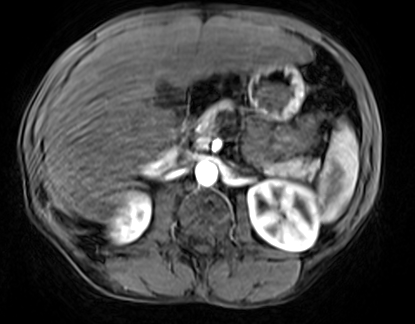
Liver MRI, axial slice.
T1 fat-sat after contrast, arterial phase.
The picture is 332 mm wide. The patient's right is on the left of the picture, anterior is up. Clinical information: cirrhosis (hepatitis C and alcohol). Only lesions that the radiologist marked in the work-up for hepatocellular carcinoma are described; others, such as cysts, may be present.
FINDINGS: There is a 2.2 cm segment 5 lesion. It is hyperenhancing in the arterial phase. This slice passes off its center.
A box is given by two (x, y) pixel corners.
Bounding box of the lesion: (84, 69)-(99, 81).
Summary: With all sequences, the radiologist's category is LI-RADS LR-5. Tissue diagnosis: poorly differentiated HCC.